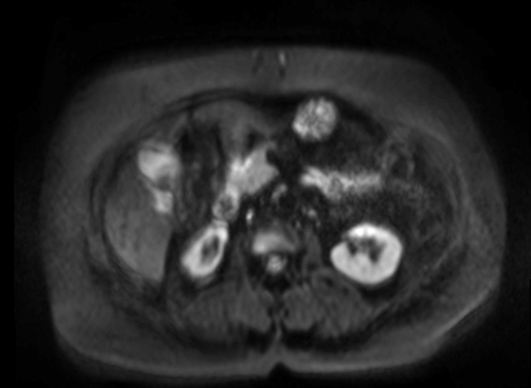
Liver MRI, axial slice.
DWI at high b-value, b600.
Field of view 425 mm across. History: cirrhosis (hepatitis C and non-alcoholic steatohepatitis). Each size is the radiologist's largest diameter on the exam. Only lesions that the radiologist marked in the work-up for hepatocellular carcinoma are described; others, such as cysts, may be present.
FINDINGS: An 18 mm segment 5 nodule is seen. It is brighter than the liver on high b-value diffusion.
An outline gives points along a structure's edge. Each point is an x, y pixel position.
Outline of the nodule: (159, 194) (168, 194) (171, 197) (171, 201) (173, 203) (171, 209) (164, 211) (157, 207) (157, 196).
Summary: Reading of the full exam: LR-5, definitely HCC. HCC by imaging criteria.